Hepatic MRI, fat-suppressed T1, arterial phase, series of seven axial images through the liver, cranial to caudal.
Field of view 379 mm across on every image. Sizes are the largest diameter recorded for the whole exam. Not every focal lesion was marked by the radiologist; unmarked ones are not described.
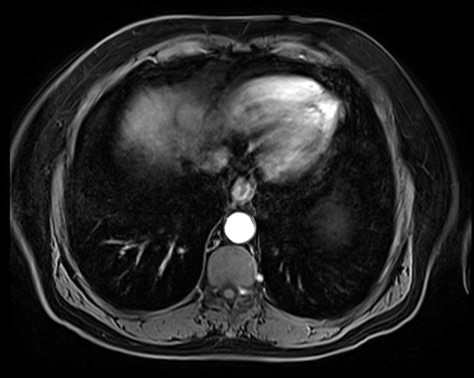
Image 1 of 7
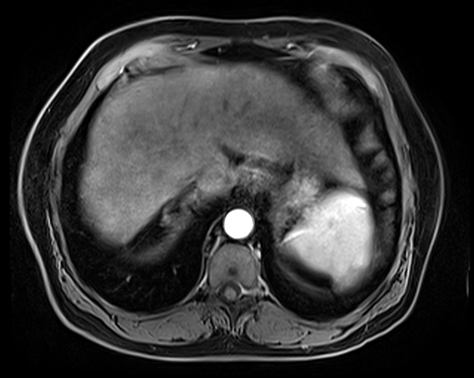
Image 2 of 7
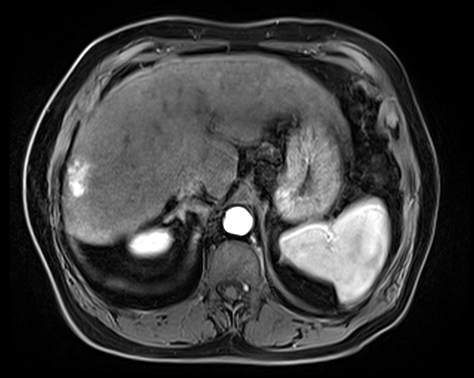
Image 3 of 7
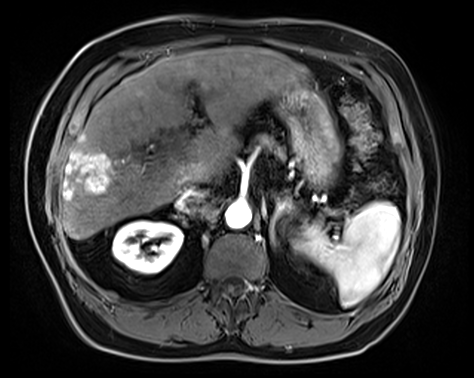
Image 4 of 7: An observation of 63 mm in segments 5, 6, 7 and 8 is hyperenhancing in the arterial phase.
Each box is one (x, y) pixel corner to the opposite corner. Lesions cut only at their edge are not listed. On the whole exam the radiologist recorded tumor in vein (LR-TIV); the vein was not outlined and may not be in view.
Position of the observation: (62, 133) to (113, 201).
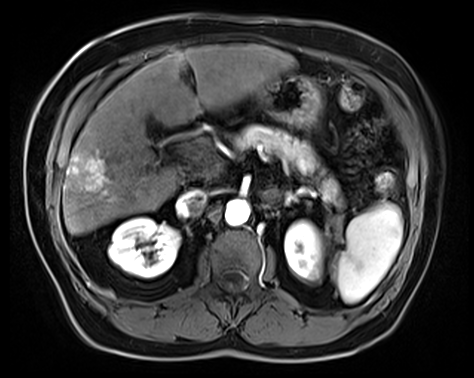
Image 5 of 7: The observation is seen again. The observation lies within (65, 151) to (114, 202).
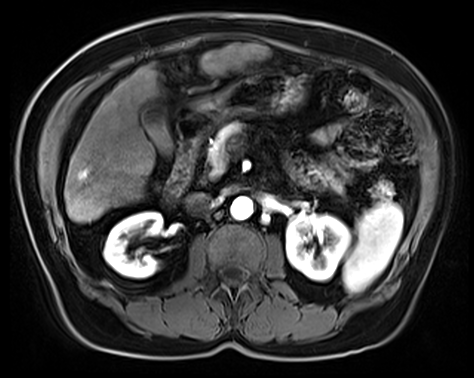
Image 6 of 7
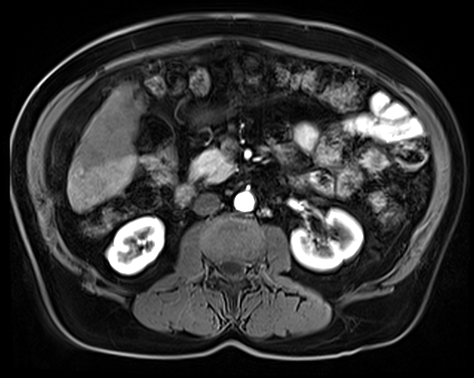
Image 7 of 7
Marked on the whole exam (one): 63 mm observation in segments 5, 6, 7 and 8, biopsy-proven HCC. The liver is cirrhotic. The radiologist recorded extensive cirrhotic distortion, a nodular contour and varices as a sign of portal hypertension.